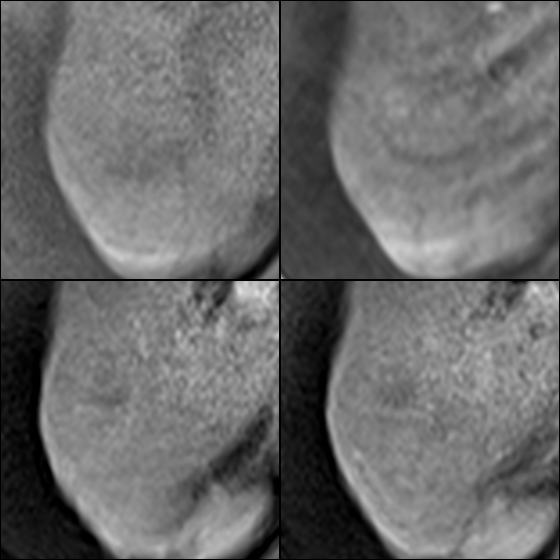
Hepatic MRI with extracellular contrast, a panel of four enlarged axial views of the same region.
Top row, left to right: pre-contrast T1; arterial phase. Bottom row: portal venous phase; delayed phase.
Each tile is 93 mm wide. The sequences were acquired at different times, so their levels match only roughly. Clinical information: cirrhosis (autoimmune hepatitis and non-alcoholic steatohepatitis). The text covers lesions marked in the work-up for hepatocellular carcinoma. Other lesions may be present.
Findings: There is a 15 mm observation in segment 6. It shows arterial phase hyperenhancement. It shows washout in the portal venous phase and has no enhancing capsule. It is darker than the liver in the delayed phase (washout). It has no correlate on pre-contrast T1. It is cut away from its widest part on these views.
IMPRESSION: Observation of 15 mm in segment 6. Major LI-RADS features recorded: arterial phase hyperenhancement and washout. LR-5, definitely HCC. Diagnosed as hepatocellular carcinoma on imaging.